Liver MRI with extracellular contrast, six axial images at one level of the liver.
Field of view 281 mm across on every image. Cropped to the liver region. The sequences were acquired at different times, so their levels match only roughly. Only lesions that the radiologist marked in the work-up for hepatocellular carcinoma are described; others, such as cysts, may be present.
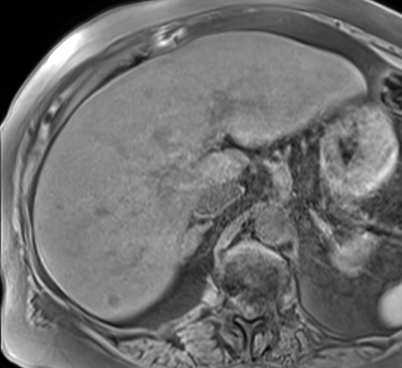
1. Fat-suppressed T1 before contrast. A 16 mm segment VII lesion is visible on pre-contrast T1.
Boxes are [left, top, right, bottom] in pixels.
Bounding box of the lesion: [106, 293, 120, 310].
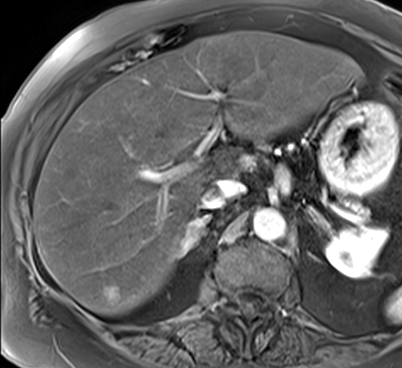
2. Arterial phase T1 with fat suppression. The lesion is hyperenhancing in the arterial phase. Position of the lesion: [104, 286, 119, 305].
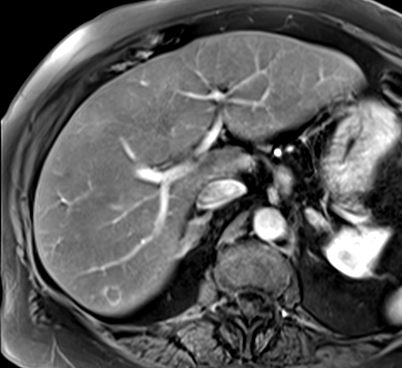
3. Portal venous phase T1 with fat suppression. The lesion has nearly the same signal as the liver in the portal venous phase and is bordered by an enhancing capsule. The lesion lies within [104, 286, 120, 305].
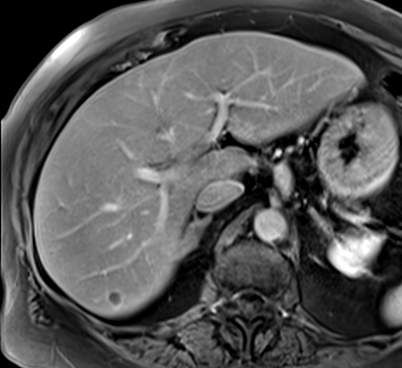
4. Fat-suppressed T1, delayed phase. The lesion is darker than the liver in the delayed phase (washout) and is bordered by an enhancing capsule. Position of the lesion: [106, 289, 122, 309].
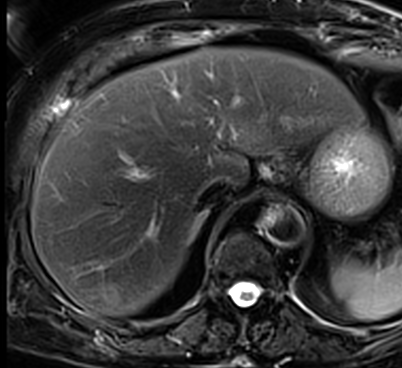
5. T2 fat-sat. The lesion has high signal on T2. The lesion lies within [104, 284, 118, 305].
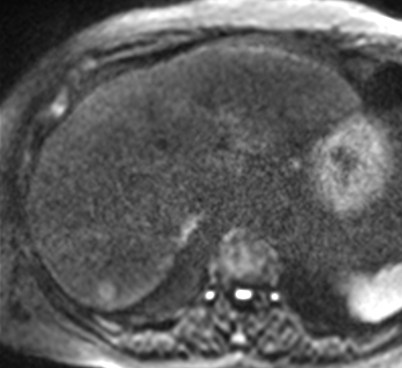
6. DWI at high b-value (b = 800). The lesion is brighter than the liver on high b-value diffusion. Position of the lesion: [100, 281, 115, 300].
- Impression: Lesion of 16 mm in segment VII. Further features on the exam: fat in the lesion. LI-RADS category LR-5 (definitely HCC). Diagnosed as hepatocellular carcinoma on imaging.